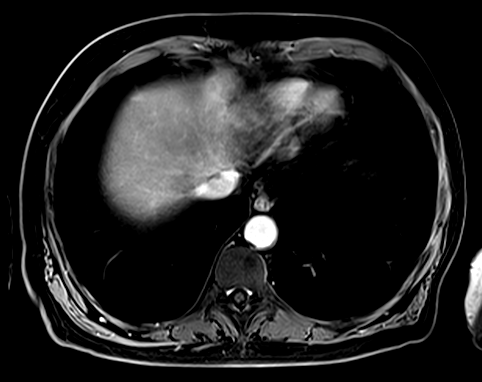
MRI abdomen, liver protocol, transverse image.
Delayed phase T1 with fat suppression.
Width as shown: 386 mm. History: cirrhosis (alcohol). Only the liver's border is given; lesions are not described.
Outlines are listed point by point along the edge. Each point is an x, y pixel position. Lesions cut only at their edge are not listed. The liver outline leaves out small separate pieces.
Liver outline: 188,83 215,83 226,88 245,118 246,125 248,127 249,140 247,140 231,158 220,172 217,180 206,193 191,201 160,223 137,223 118,207 108,185 107,160 108,151 110,149 111,131 122,107 135,94 154,86 186,85.